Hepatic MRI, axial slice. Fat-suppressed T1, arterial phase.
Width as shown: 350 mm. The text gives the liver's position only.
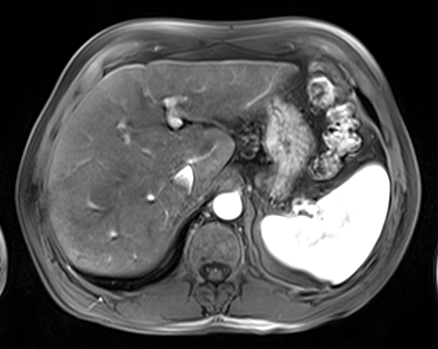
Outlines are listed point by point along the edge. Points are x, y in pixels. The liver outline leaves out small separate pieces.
The liver's border passes through (149, 64) (289, 65) (294, 69) (294, 74) (288, 81) (276, 86) (255, 108) (237, 118) (222, 118) (215, 115) (207, 115) (205, 113) (195, 113) (191, 111) (185, 98) (175, 91) (170, 91) (162, 99) (166, 122) (165, 126) (169, 132) (179, 133) (198, 127) (203, 129) (217, 129) (232, 141) (232, 148) (220, 169) (209, 181) (200, 197) (195, 202) (190, 202) (180, 214) (160, 256) (153, 264) (141, 273) (108, 273) (106, 271) (99, 271) (79, 264) (67, 252) (62, 237) (52, 217) (52, 205) (50, 203) (50, 185) (52, 183) (52, 175) (54, 172) (55, 157) (70, 118) (80, 103) (86, 99) (91, 92) (93, 92) (114, 72) (123, 70) (126, 67) (145, 67).